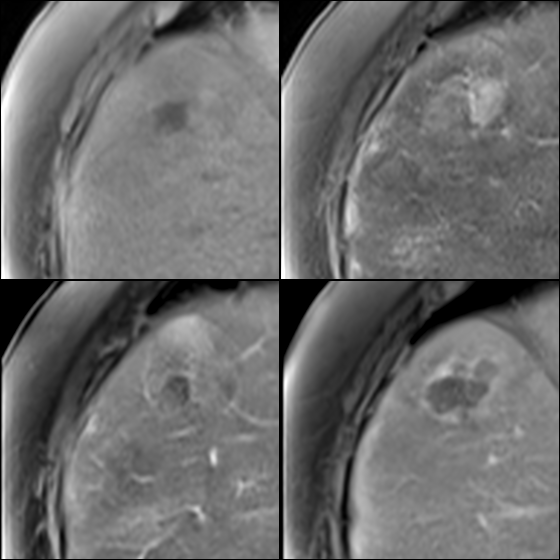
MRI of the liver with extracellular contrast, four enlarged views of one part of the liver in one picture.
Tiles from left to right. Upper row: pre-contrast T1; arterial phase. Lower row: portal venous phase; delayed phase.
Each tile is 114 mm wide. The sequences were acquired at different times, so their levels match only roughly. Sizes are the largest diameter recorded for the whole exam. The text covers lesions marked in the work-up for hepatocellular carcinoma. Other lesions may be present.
This image shows a 57 mm mass in segment 8. It is about isointense to the liver on pre-contrast T1. It enhances more than the liver in the arterial phase. It is partly darker than the liver in the portal venous phase (subtle washout). It washes out in the delayed phase and is bordered by an enhancing capsule. These views pass off its widest part.
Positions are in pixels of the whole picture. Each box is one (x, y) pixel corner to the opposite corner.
On the portal venous phase tile, the mass lies within (144, 339) to (236, 422). On the pre-contrast T1 tile, the mass lies within (152, 47) to (246, 142). Major LI-RADS features recorded: arterial phase hyperenhancement, washout and an enhancing capsule. Also recorded: mosaic architecture and fat in the lesion. LI-RADS LR-5. HCC by imaging criteria.